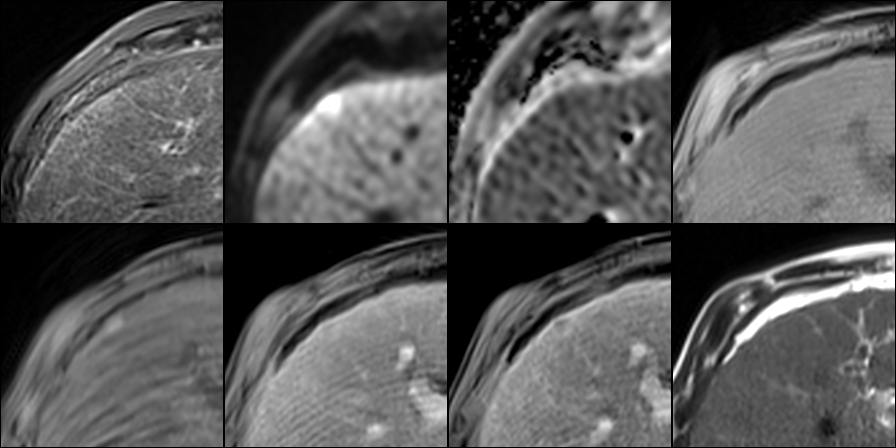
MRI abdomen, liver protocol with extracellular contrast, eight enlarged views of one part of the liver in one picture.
Top row, left to right: fat-suppressed T2; high-b DWI; ADC map; pre-contrast T1. Bottom row: arterial phase; portal venous phase; delayed phase; T2 HASTE.
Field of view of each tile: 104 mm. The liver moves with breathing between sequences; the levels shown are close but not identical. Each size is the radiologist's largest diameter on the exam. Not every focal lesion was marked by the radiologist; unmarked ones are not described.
There is an observation of 1.1 cm in segment 5. It is hyperenhancing in the arterial phase. It is about isointense to the liver in the delayed phase and has an enhancing capsule. It cannot be told from the liver on T2, on the ADC map, on pre-contrast T1 or in the portal venous phase. Washout in the delayed phase was recorded for this lesion and is subtle at most on these views.
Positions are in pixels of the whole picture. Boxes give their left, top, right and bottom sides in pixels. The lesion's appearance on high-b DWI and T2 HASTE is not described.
On the delayed phase tile, the observation lies within left=552, top=317, right=569, bottom=334. On the arterial phase tile, the observation lies within left=104, top=319, right=123, bottom=334. Major LI-RADS features recorded: arterial phase hyperenhancement, washout and an enhancing capsule. LR-5, definitely HCC. Diagnosed as hepatocellular carcinoma on imaging.